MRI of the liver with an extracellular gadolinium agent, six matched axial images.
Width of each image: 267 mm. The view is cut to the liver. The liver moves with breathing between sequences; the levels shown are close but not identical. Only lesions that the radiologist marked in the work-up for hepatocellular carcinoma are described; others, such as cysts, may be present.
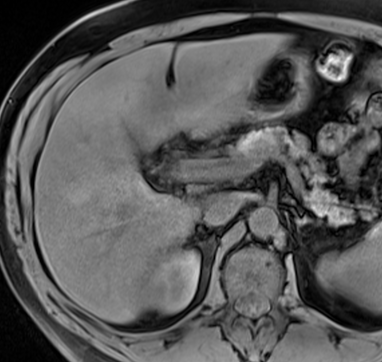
1. Fat-suppressed T1 before contrast. A 2.4 cm lesion in segment 5 is slightly brighter than the liver on pre-contrast T1.
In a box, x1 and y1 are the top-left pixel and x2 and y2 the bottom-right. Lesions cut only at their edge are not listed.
The lesion lies within x1=65 y1=180 x2=90 y2=203.
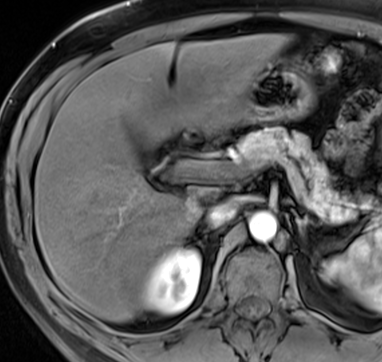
2. Fat-suppressed T1, arterial phase. The lesion has no correlate in the arterial phase.
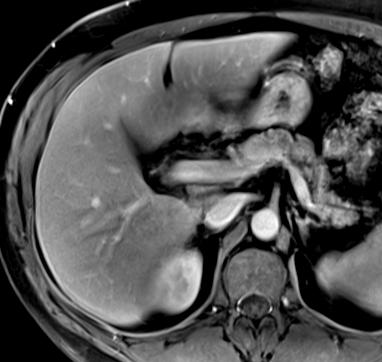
3. Portal venous phase T1 with fat suppression. The lesion cannot be told from the liver in the portal venous phase.
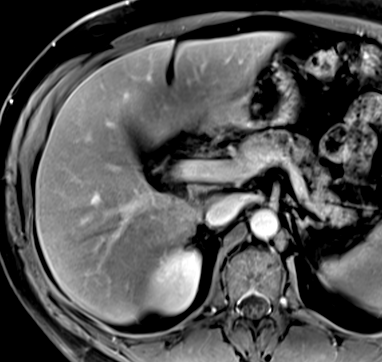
4. Delayed phase T1 with fat suppression. The lesion is not visible in the delayed phase.
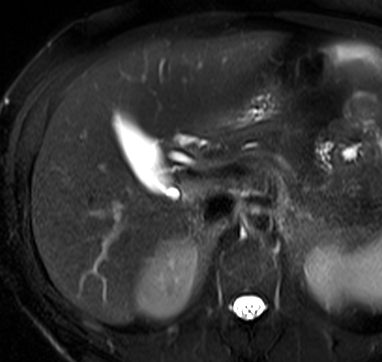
5. Fat-suppressed T2. The lesion is not visible on T2.
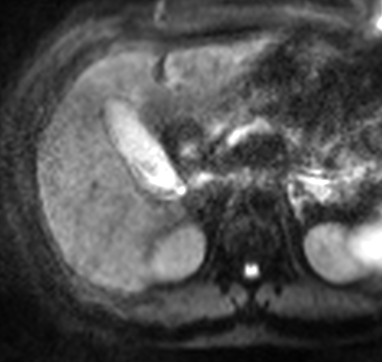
6. Diffusion-weighted, high b-value (b = 600 s/mm²). The lesion is not visible on high b-value diffusion.
Impression: 2.4 cm lesion in segment 5. LR-3 (intermediate probability of malignancy). Recorded as a presumed dysplastic nodule; not diagnosed as HCC.